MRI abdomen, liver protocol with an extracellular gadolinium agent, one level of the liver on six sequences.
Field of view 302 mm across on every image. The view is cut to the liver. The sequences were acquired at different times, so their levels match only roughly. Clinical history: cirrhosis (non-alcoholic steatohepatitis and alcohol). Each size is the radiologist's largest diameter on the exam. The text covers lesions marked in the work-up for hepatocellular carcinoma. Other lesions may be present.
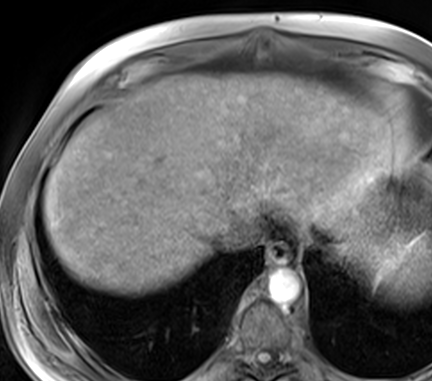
Image 1 of 6: Unenhanced T1 fat-sat. The lesion of 2.8 cm in segment II cannot be told from the liver on pre-contrast T1.
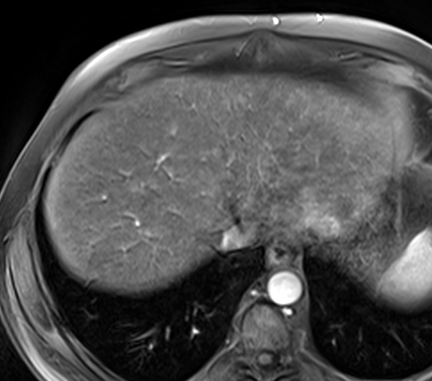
Image 2 of 6: T1 fat-sat after contrast, arterial phase. The lesion shows arterial phase hyperenhancement.
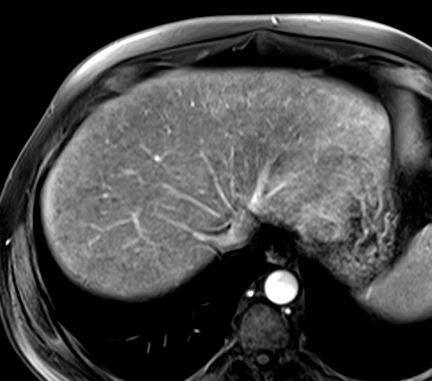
Image 3 of 6: Fat-suppressed T1, portal venous phase. The lesion shows washout in the portal venous phase.
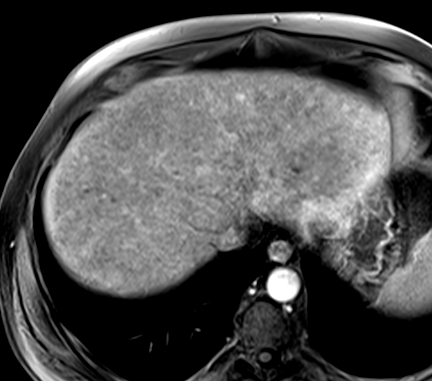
Image 4 of 6: Delayed phase T1 with fat suppression. The lesion washes out in the delayed phase and is bordered by an enhancing capsule.
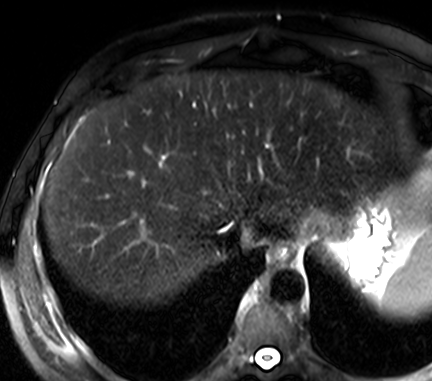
Image 5 of 6: Fat-suppressed T2. The lesion is hyperintense on T2.
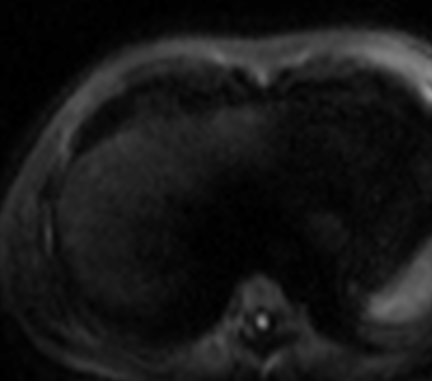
Image 6 of 6: Diffusion-weighted, high b-value (b = 800). The lesion is markedly hyperintense on high b-value diffusion.
Conclusion: 2.8 cm segment II lesion. Major LI-RADS features recorded: arterial phase hyperenhancement, washout and an enhancing capsule. LI-RADS LR-5. HCC by imaging criteria.